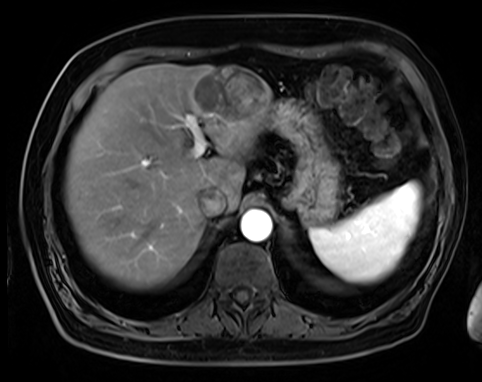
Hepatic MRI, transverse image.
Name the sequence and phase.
Fat-suppressed T1, arterial phase.
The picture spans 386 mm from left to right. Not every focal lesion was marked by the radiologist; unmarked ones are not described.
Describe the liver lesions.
This image shows a 6.2 cm lesion in segments II and III. It is darker than the liver in the arterial phase. Arterial phase hyperenhancement was recorded for this lesion but is not obvious on this image.
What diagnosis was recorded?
On the whole exam it was read as LR-5, definitely HCC. HCC by imaging criteria.